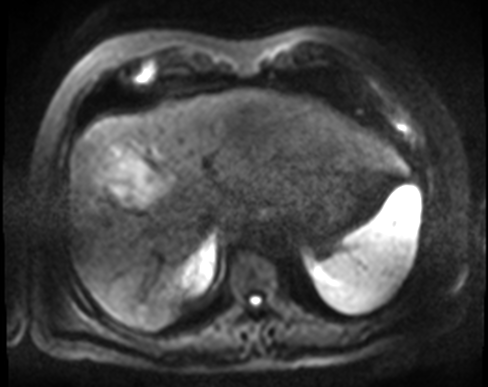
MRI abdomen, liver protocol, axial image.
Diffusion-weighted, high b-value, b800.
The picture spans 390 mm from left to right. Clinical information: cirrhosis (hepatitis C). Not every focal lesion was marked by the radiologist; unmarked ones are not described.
FINDINGS: There is a 70 mm mass in segment VIII. It is brighter than the liver on high b-value diffusion. This slice passes off its center.
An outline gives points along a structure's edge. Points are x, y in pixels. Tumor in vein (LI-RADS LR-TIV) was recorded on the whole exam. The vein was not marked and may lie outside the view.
The outline of the mass runs through (129, 160) (141, 162) (160, 181) (158, 195) (147, 206) (141, 206) (135, 202) (126, 204) (117, 197) (113, 189) (111, 183) (113, 172) (121, 164).
Impression: Recorded as hepatocellular carcinoma.